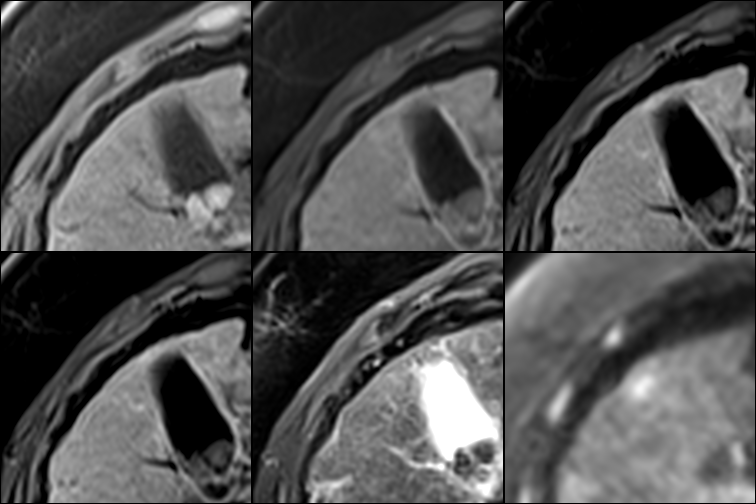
Hepatic MRI with extracellular contrast, a panel of six enlarged axial views of the same region.
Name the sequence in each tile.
Top row, left to right: pre-contrast T1; arterial phase; portal venous phase. Bottom row: delayed phase; fat-suppressed T2; high-b DWI.
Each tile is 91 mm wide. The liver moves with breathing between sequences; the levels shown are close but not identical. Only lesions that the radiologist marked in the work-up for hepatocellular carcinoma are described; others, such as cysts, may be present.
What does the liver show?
This image shows a 1.3 cm segment 5 nodule. It shows arterial phase hyperenhancement. It is slightly brighter than the liver on T2. It is brighter than the liver on high b-value diffusion. It is not visible on pre-contrast T1, in the portal venous phase or in the delayed phase.
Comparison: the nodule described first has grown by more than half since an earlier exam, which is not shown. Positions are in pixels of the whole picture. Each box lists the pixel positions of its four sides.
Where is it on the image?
On the arterial phase tile, the nodule lies within left=371, top=125, right=403, bottom=143.
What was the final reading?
1.3 cm segment 5 nodule. LR-4, probably HCC. The major features alone would give LR-5; the radiologist chose one step lower. Tissue diagnosis: well differentiated HCC.